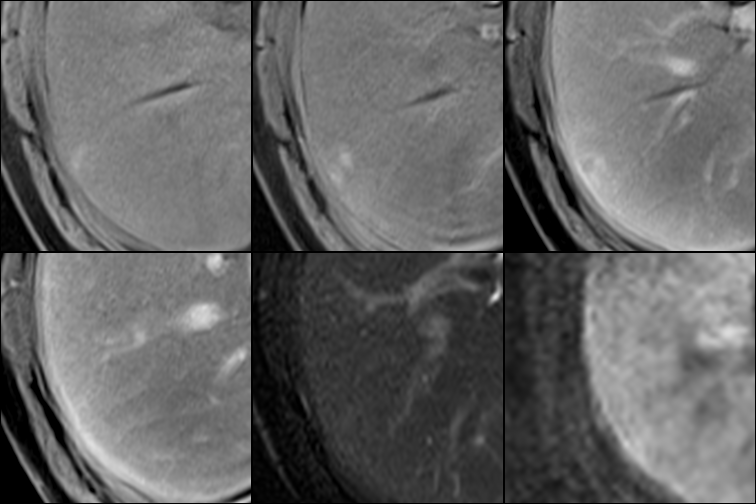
Liver MRI with extracellular contrast, six enlarged views of one part of the liver in one picture.
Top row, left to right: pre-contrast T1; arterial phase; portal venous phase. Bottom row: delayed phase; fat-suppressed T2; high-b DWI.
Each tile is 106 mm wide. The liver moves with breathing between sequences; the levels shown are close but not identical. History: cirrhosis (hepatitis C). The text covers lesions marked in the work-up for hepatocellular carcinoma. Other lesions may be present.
There is a 1.9 cm segment 7 lesion. It has nearly the same signal as the liver on pre-contrast T1. It shows arterial phase hyperenhancement. It has nearly the same signal as the liver in the portal venous phase and is bordered by an enhancing capsule. It is about isointense to the liver in the delayed phase. It has no correlate on T2. The radiologist also recorded washout in the portal venous phase, which is at most subtle on these views.
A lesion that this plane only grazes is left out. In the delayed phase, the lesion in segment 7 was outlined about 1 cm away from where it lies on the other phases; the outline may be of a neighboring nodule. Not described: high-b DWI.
Major LI-RADS features recorded: arterial phase hyperenhancement, washout and an enhancing capsule. LI-RADS LR-5. Tissue diagnosis: well differentiated HCC.